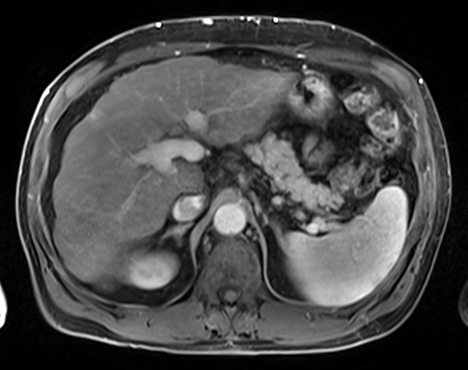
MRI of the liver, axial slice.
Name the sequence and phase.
Arterial phase T1 with fat suppression.
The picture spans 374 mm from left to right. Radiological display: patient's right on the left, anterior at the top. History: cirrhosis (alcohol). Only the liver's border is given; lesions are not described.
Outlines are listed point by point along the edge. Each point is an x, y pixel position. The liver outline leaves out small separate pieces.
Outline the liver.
The outline of the liver runs through 190,57 204,59 219,66 270,75 302,74 302,76 288,90 286,96 273,105 269,119 256,129 247,130 221,144 207,141 202,137 202,133 210,125 210,114 204,107 194,105 186,108 181,115 181,118 186,120 186,128 183,132 174,132 163,137 151,138 128,153 127,164 132,169 150,168 167,176 179,174 185,165 197,166 201,172 201,185 179,194 174,199 158,230 130,255 120,281 105,291 90,280 76,274 56,244 55,232 58,216 56,191 58,178 63,168 65,151 70,139 85,119 106,94 131,71 161,61.